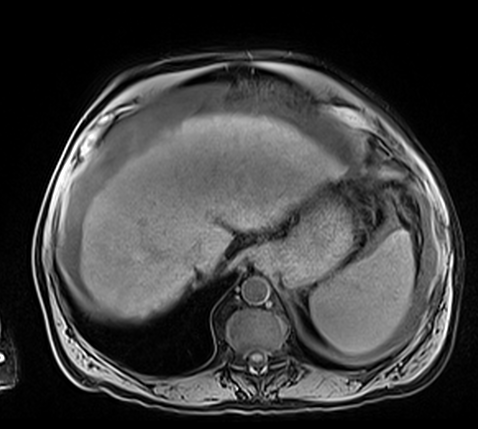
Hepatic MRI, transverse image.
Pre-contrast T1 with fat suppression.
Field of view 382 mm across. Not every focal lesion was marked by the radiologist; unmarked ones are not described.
FINDINGS: A 1.5 cm lesion in segment 7 is seen. It is slightly brighter than the liver on pre-contrast T1.
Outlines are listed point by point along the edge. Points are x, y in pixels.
Outline of the lesion: 138,247 150,253 150,255 142,263 135,259 133,256 133,252.
Conclusion: With all sequences, the radiologist's category is LR-5 (definitely HCC). Tissue diagnosis: moderately differentiated HCC.